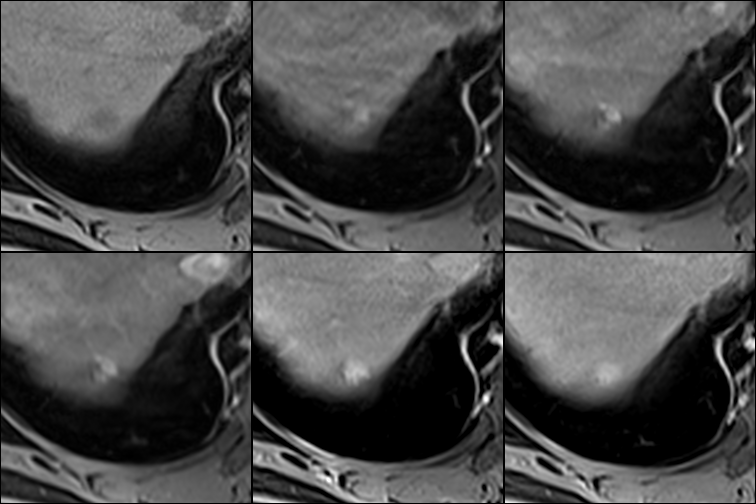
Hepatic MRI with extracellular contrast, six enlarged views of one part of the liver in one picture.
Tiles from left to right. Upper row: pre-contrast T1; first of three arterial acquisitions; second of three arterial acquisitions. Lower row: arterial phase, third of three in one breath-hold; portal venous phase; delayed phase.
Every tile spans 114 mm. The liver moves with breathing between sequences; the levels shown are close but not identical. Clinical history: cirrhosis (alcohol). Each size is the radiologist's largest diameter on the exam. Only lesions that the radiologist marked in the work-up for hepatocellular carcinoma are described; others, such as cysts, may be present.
A 1.5 cm segment 7 lesion is seen. It is darker than the liver on pre-contrast T1. It is brighter than the liver in the arterial phase. It stays brighter than the liver in the portal venous phase (no washout) and has no enhancing capsule. It stays brighter than the liver in the delayed phase (no washout).
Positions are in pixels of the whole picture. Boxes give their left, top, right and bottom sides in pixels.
On the third arterial phase tile, the lesion lies within left=91, top=360, right=116, bottom=385. LI-RADS category LR-2 (probably benign). Recorded as a hemangioma.